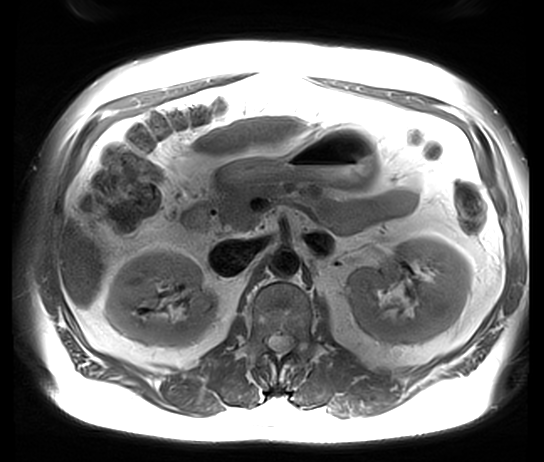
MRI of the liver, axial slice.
T2, fat suppression incomplete.
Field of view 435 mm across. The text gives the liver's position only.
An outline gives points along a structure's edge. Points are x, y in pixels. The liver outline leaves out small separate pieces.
The outline of the liver runs through (66, 235) (78, 239) (88, 249) (97, 265) (97, 287) (95, 289) (93, 300) (88, 305) (78, 305) (74, 303) (66, 290) (66, 283) (62, 276) (61, 268) (62, 238). Another part of it: (244, 120) (290, 120) (296, 125) (292, 129) (273, 137) (261, 137) (259, 139) (249, 139) (241, 142) (229, 142) (227, 144) (217, 145) (214, 147) (200, 147) (197, 145) (197, 140) (211, 131).